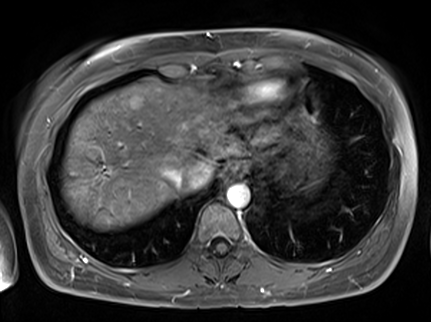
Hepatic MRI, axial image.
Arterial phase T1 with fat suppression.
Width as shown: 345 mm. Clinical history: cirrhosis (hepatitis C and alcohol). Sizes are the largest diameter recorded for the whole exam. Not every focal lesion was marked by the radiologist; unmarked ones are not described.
Findings: This image shows a 12 mm lesion in segment 4. It is hyperenhancing in the arterial phase.
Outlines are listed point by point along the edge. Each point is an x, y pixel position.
The outline of the lesion runs through 133,96 138,96 142,99 142,106 139,109 133,109 130,106 130,99.
Conclusion: On the whole exam it was read as LI-RADS category LR-3 (intermediate probability of malignancy). The radiologist's working diagnosis was a dysplastic nodule.